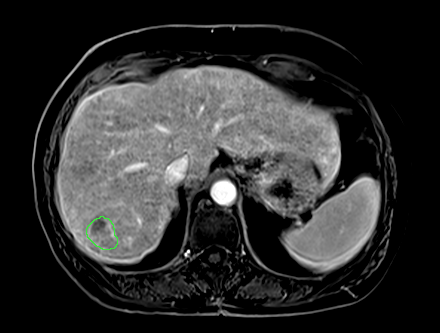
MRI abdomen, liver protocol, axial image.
Delayed phase T1 with fat suppression.
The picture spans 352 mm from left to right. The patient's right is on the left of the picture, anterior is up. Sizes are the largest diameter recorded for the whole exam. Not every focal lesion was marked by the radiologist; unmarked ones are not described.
Reading: A mass of 3.0 cm in segment 7 is seen. It shows washout in the delayed phase. The radiologist also recorded an enhancing capsule in the delayed phase.
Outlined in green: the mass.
Conclusion: On the whole exam it was read as LI-RADS LR-5. HCC by imaging criteria.